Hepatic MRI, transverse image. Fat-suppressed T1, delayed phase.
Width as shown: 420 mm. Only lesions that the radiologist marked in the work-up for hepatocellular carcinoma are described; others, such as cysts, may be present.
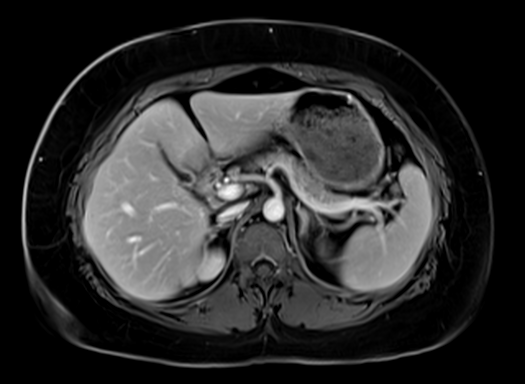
Description: A lesion of 14 mm in segment V is seen. It has nearly the same signal as the liver in the delayed phase and has no enhancing capsule. It is cut away from its widest part here.
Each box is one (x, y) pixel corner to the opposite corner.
Position of the lesion: (200, 207) to (207, 217).